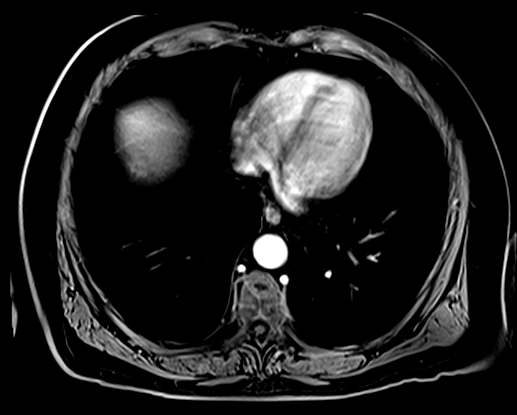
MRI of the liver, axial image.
Delayed phase T1 with fat suppression.
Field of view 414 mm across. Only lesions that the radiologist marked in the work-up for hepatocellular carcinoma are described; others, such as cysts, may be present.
This image shows a 1.9 cm segment VIII nodule. It shows subtle washout in the delayed phase and has no enhancing capsule. This slice passes off its center. On the whole exam it was read as LI-RADS LR-4. The radiologist's working diagnosis was a dysplastic nodule.